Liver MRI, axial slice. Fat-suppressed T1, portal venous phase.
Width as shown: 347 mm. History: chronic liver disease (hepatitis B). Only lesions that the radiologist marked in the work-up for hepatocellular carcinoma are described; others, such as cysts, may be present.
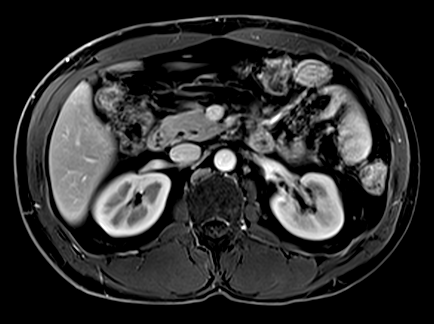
Conclusion: No HCC was found on this exam.
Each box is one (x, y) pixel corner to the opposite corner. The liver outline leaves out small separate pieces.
Bounding box of the liver: (49, 81) to (110, 220). Another part of it: (108, 63) to (136, 68).